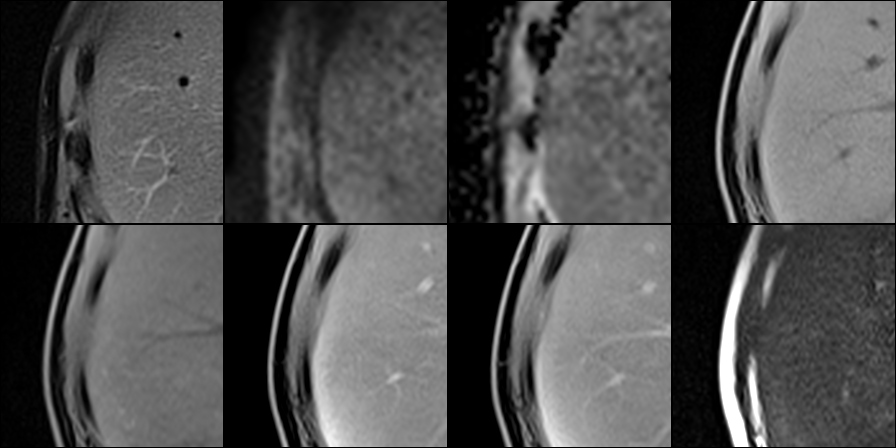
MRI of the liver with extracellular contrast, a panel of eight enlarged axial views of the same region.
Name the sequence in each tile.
Tiles from left to right. Upper row: fat-suppressed T2; high-b DWI; ADC map; pre-contrast T1. Lower row: arterial phase; portal venous phase; delayed phase; T2 HASTE.
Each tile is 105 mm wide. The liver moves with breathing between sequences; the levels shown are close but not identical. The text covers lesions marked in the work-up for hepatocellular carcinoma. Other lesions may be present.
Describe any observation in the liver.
This patient had no HCC. Chronic liver disease without cirrhosis.